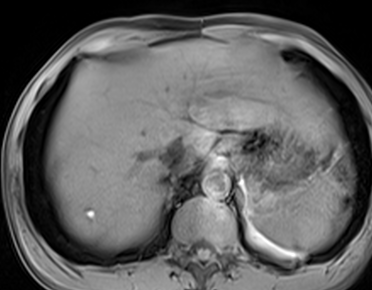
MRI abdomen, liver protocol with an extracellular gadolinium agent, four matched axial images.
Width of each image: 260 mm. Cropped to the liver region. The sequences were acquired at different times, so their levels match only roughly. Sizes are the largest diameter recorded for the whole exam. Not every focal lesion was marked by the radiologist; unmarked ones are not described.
(1/4) Pre-contrast T1 with fat suppression. A nodule of 10 mm in segment 7 is hyperintense on pre-contrast T1.
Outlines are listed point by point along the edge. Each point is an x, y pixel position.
Outline of the nodule: 86,208 92,208 95,211 91,219 84,211.
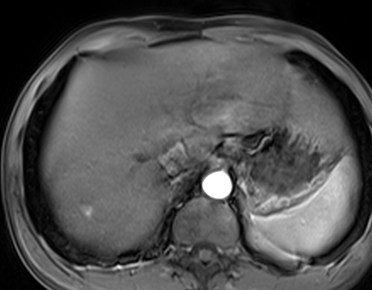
(2/4) Fat-suppressed T1, arterial phase. The nodule is hyperintense in the arterial phase. The outline of the nodule runs through 83,204 92,208 90,215 86,215 81,210.
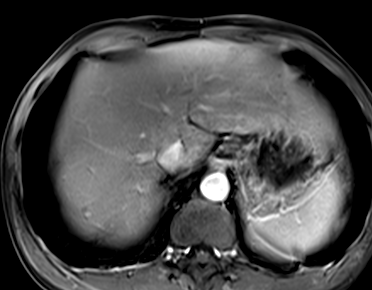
(3/4) Fat-suppressed T1, portal venous phase. The nodule has nearly the same signal as the liver in the portal venous phase and shows no capsule. Outline of the nodule: 85,206 87,206 92,212 92,215 89,218 85,218 81,211.
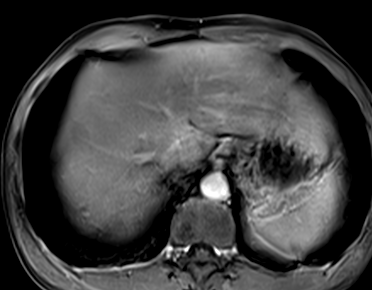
(4/4) Delayed phase T1 with fat suppression. The nodule shows washout in the delayed phase. The outline of the nodule runs through 83,202 86,202 89,205 89,213 83,213 81,211 80,206.
Major features: arterial phase hyperenhancement and washout. Also recorded: blood products in the lesion. LR-5, definitely HCC. HCC by imaging criteria.